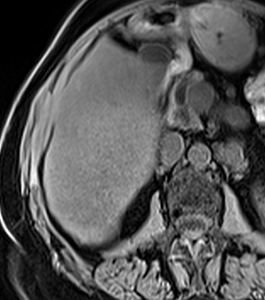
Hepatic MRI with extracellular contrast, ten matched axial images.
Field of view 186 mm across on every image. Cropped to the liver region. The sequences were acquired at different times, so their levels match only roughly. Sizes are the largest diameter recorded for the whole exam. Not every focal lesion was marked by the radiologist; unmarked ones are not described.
(1/10) Unenhanced T1 fat-sat.
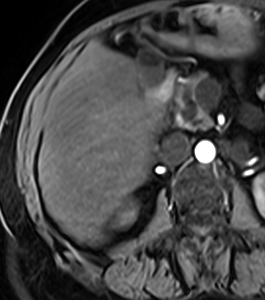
(2/10) Arterial phase, first of three in one breath-hold.
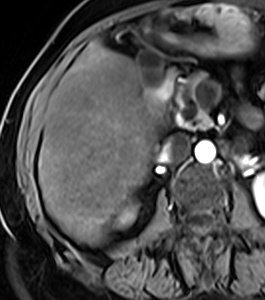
(3/10) Arterial phase, second of three in one breath-hold.
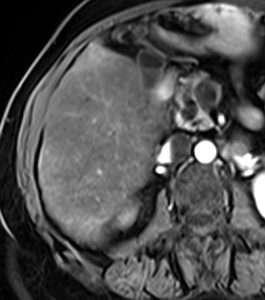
(4/10) Third of three arterial acquisitions.
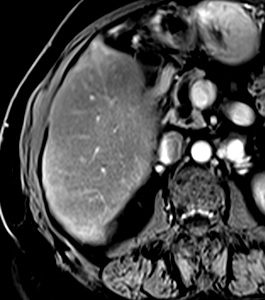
(5/10) Portal venous phase T1 with fat suppression.
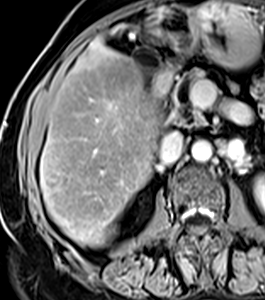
(6/10) T1 fat-sat after contrast, delayed phase.
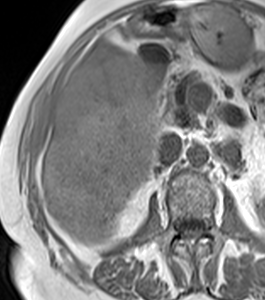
(7/10) T1 in-phase.
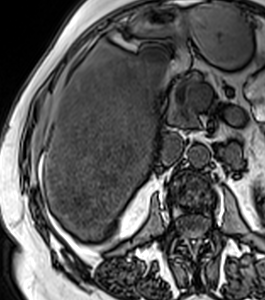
(8/10) Opposed-phase T1.
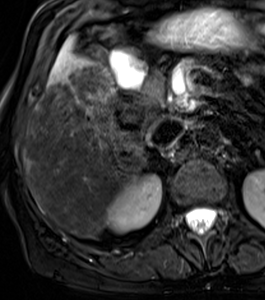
(9/10) Fat-suppressed T2.
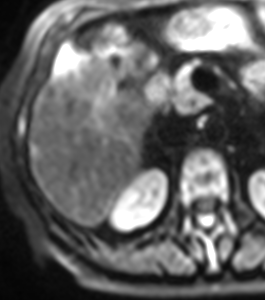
(10/10) DWI at high b-value (b = 600).
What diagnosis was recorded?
This patient had no HCC. The liver is cirrhotic.